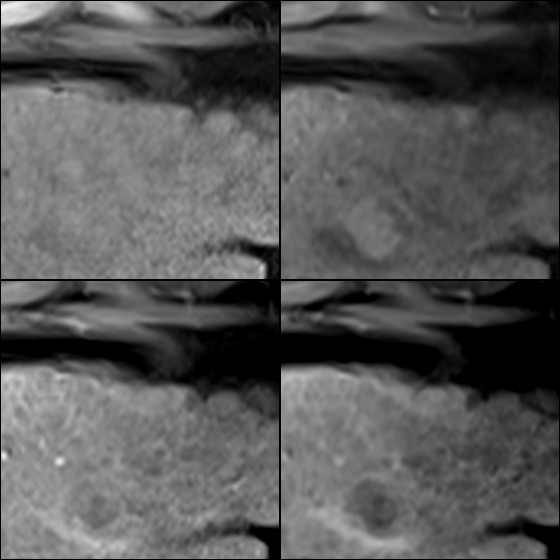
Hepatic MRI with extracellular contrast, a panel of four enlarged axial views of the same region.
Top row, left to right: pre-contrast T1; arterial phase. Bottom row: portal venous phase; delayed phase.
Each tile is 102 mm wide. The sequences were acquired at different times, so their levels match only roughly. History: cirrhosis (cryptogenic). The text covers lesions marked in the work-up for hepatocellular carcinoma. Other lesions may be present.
Description: This image shows an observation of 10 mm in segment 2. It enhances more than the liver in the arterial phase. It is not visible on pre-contrast T1, in the portal venous phase or in the delayed phase. Seen only after contrast and without washout or capsule, it fits nodule-like arterial phase hyperenhancement (NAPH).
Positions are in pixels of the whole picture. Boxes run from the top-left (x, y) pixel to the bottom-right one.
On the arterial phase tile, the observation in segment 2 lies within (455, 108) to (476, 128).
Impression: Observation of 10 mm in segment 2. Major features: arterial phase hyperenhancement. LR-3, intermediate probability of malignancy. The radiologist's working diagnosis was a dysplastic nodule. A further 31 mm segment 4 observation is also in view (LR-5, HCC by imaging).